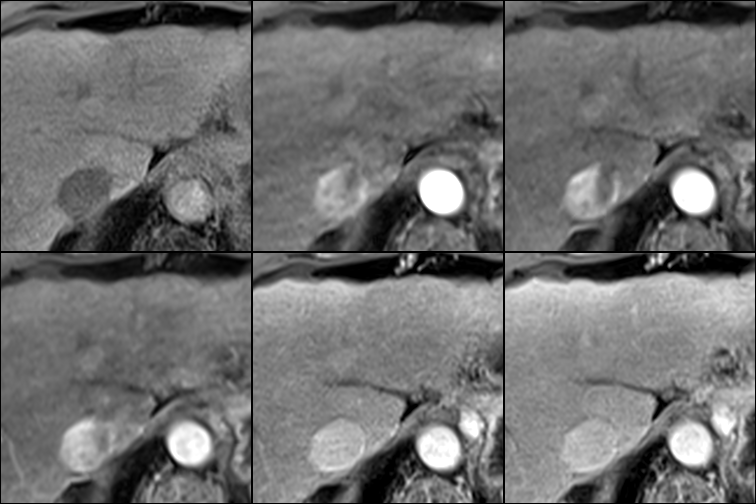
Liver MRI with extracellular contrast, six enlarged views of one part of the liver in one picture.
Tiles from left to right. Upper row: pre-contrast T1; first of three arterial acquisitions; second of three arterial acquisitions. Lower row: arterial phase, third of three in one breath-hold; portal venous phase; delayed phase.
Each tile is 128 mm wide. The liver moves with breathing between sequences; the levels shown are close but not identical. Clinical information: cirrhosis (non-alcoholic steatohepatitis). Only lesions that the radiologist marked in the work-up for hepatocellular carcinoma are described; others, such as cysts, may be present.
FINDINGS: A 16 mm nodule in segment 4 is seen. It is slightly brighter than the liver on pre-contrast T1. It is hyperintense in the arterial phase. It has no correlate in the portal venous phase or in the delayed phase.
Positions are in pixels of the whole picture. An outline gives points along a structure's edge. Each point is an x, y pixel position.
On the third arterial phase tile, the outline of the nodule runs through 95,348 102,350 102,359 94,370 82,369 82,359.
Impression: 16 mm nodule in segment 4. LI-RADS LR-3. Recorded as a presumed dysplastic nodule; not diagnosed as HCC.